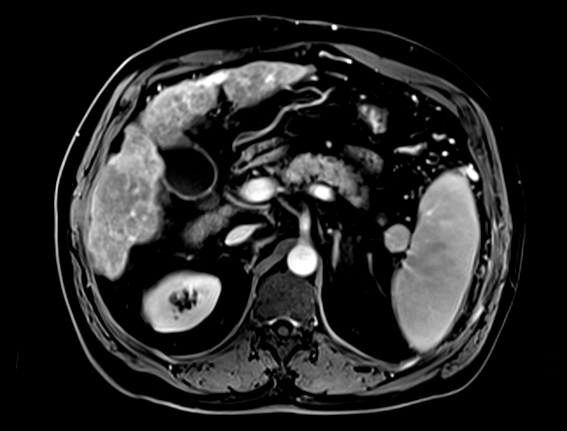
Hepatic MRI, axial image.
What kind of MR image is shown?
Fat-suppressed T1, delayed phase.
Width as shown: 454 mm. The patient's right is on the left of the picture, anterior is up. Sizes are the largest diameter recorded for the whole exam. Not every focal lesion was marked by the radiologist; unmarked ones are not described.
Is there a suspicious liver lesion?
48 mm lesion in segment 5. It is brighter than the liver in the delayed phase. The radiologist also recorded an enhancing capsule in the delayed phase. Washout in the delayed phase was recorded for this lesion but is not obvious on this image.
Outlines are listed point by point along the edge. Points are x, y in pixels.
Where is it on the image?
The outline of the lesion runs through (146, 140) (153, 145) (155, 154) (164, 163) (162, 174) (152, 185) (128, 172) (119, 172) (110, 161) (114, 156) (132, 154) (142, 147).